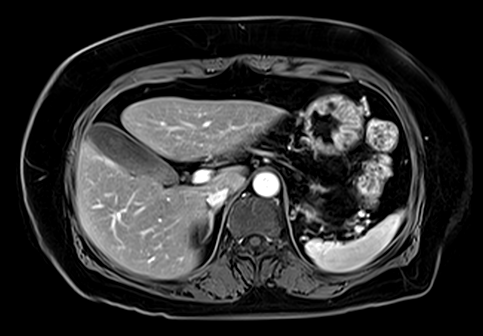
MRI abdomen, liver protocol, transverse image.
T1 fat-sat after contrast, portal venous phase.
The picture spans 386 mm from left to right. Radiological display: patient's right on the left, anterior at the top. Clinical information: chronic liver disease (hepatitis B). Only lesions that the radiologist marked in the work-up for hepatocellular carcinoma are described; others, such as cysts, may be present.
No HCC was found on this exam.
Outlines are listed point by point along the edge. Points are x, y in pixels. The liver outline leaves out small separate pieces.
The outline of the liver runs through 86,142 101,157 116,166 121,167 132,178 149,178 159,185 163,191 169,191 179,187 204,187 210,183 213,178 227,172 238,172 242,176 243,178 241,183 234,190 231,190 230,186 224,186 206,197 205,205 209,214 202,224 197,224 190,231 190,243 194,258 191,267 183,273 175,273 173,275 155,275 153,273 141,272 132,267 126,266 111,255 107,254 89,235 83,226 83,221 78,215 77,199 78,186 80,184 80,155. A separate part of the liver in this plane: 156,100 184,100 187,102 200,103 256,103 258,105 264,105 269,108 283,111 273,119 265,122 242,144 233,150 216,156 202,156 197,159 185,159 183,156 174,156 155,148 132,131 123,119 124,114 131,106.